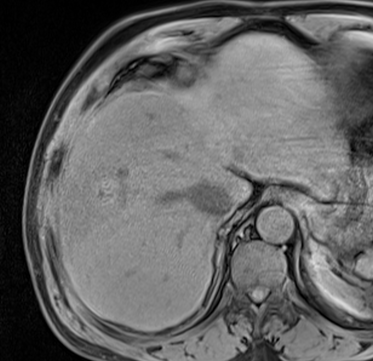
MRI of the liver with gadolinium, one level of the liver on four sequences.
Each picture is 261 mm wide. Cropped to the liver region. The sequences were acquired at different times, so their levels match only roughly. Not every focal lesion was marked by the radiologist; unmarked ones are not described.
Image 1: Fat-suppressed T1 before contrast. A 21 mm lesion in segment VIII is about isointense to the liver on pre-contrast T1.
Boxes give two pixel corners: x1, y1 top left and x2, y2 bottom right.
Bounding box of the 21 mm lesion in segment VIII: x1=62 y1=201 x2=84 y2=222.
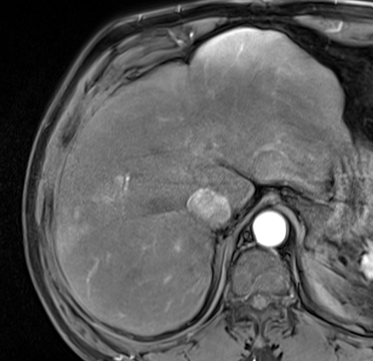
Image 2: T1 fat-sat after contrast, arterial phase. The 21 mm lesion in segment VIII has nearly the same signal as the liver in the arterial phase. Position of the 21 mm lesion in segment VIII: x1=66 y1=202 x2=86 y2=223.
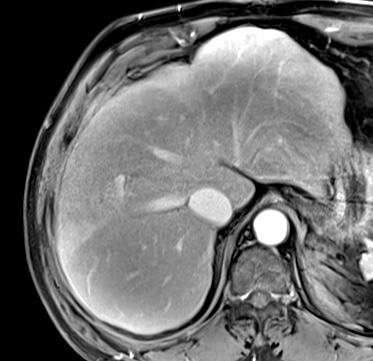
Image 3: T1 fat-sat after contrast, portal venous phase. The 21 mm lesion in segment VIII washes out in the portal venous phase. Bounding box of the 21 mm lesion in segment VIII: x1=66 y1=201 x2=86 y2=221.
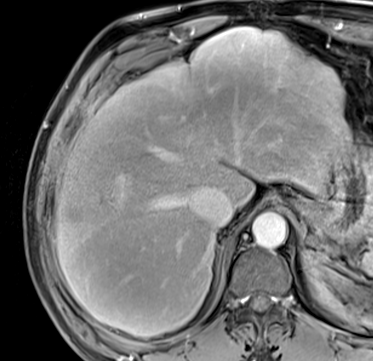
Image 4: Fat-suppressed T1, delayed phase. The 21 mm lesion in segment VIII shows washout in the delayed phase. The 21 mm lesion in segment VIII lies within x1=62 y1=205 x2=82 y2=223.
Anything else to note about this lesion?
An enhancing capsule was recorded for this lesion. Arterial phase hyperenhancement was recorded for this lesion but is not obvious on these images.
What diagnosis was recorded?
21 mm segment VIII lesion. Major features: arterial phase hyperenhancement, washout and an enhancing capsule. LI-RADS LR-5. Diagnosed as hepatocellular carcinoma on imaging. A further 37 mm lesion in segment VIII is also in view (LR-5, biopsy-proven HCC).